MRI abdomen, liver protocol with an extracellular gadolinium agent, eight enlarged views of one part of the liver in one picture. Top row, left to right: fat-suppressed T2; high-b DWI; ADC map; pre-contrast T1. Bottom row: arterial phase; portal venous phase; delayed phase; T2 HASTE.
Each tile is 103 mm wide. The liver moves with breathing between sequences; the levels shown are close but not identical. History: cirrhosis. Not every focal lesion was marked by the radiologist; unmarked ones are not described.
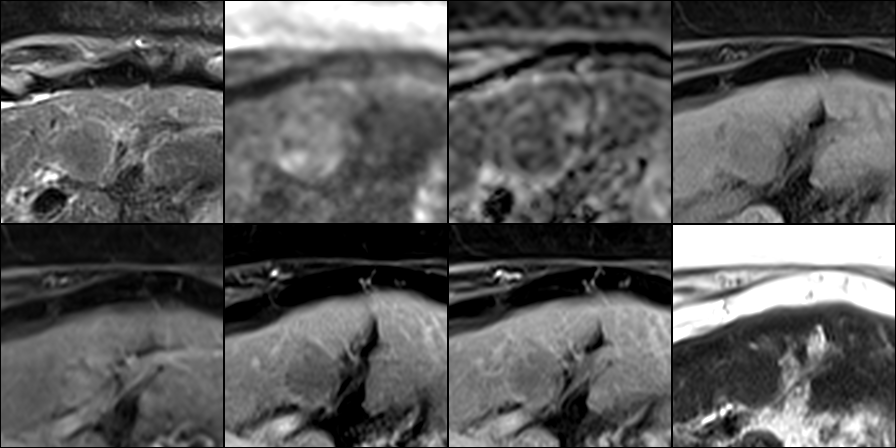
A mass of 4.4 cm in segment 4 is seen. It can be seen on T2. It is hyperintense on high b-value diffusion. It has a lower ADC than the liver. It is darker than the liver on pre-contrast T1. It shows arterial phase hyperenhancement. It is darker than the liver in the portal venous phase (washout). It washes out in the delayed phase. The radiologist also recorded an enhancing capsule.
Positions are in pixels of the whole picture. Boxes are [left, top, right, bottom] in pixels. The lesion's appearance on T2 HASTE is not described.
On the pre-contrast T1 tile, the mass lies within [727, 123, 777, 179]. Further features on the exam: fat in the lesion. LR-5, definitely HCC. HCC by imaging criteria.